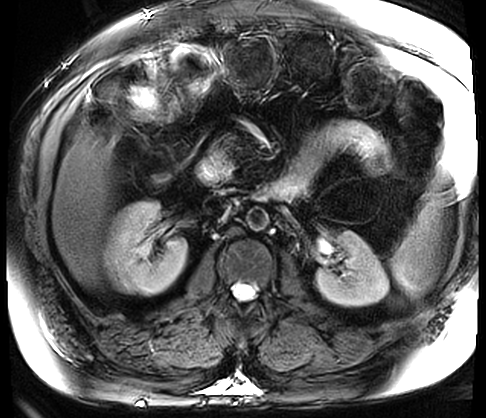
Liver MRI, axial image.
T2 with fat suppression.
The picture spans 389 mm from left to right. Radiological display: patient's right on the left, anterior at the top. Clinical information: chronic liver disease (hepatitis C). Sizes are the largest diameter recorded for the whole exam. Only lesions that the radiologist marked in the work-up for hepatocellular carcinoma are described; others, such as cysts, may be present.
Conclusion: No hepatocellular carcinoma was diagnosed in this patient.
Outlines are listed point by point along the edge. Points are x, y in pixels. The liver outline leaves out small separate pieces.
The outline of the liver runs through (87, 135) (95, 135) (98, 137) (114, 170) (115, 177) (115, 196) (108, 211) (106, 225) (101, 235) (100, 247) (98, 250) (101, 265) (101, 283) (97, 284) (86, 283) (78, 278) (73, 271) (58, 243) (54, 226) (54, 216) (52, 214) (54, 212) (55, 191) (67, 158) (72, 152) (74, 145) (81, 138).